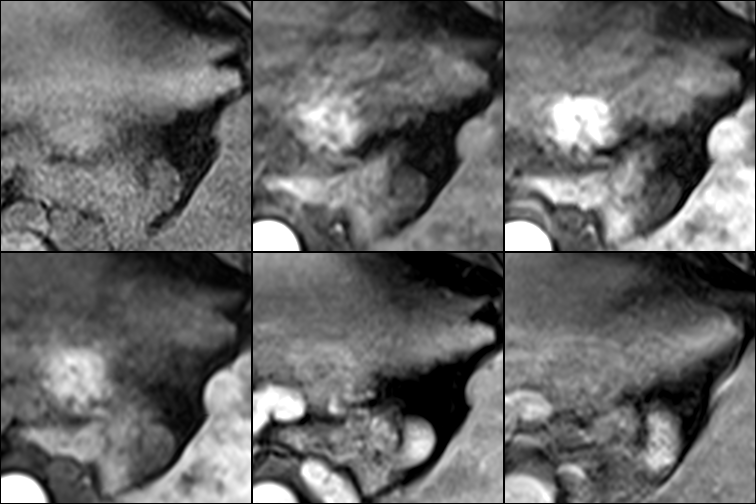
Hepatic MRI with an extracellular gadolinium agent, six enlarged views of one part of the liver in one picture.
Tiles from left to right. Upper row: pre-contrast T1; first of three arterial acquisitions; second of three arterial acquisitions. Lower row: arterial phase, third of three in one breath-hold; portal venous phase; delayed phase.
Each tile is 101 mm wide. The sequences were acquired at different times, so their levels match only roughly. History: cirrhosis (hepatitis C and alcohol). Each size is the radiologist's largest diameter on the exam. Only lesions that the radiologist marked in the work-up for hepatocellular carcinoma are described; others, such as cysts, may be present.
{"findings": "There is a 3.7 cm segment 2 observation. It has nearly the same signal as the liver on pre-contrast T1. It enhances more than the liver in the arterial phase. It is brighter than the liver in the portal venous phase and shows no capsule. It is brighter than the liver in the delayed phase. Washout was recorded for this lesion but is not obvious on these views.",
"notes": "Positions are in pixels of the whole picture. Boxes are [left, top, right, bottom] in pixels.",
"position": "Position of the observation on the third arterial phase tile: [40, 349, 107, 403].", "impression": "Observation of 3.7 cm in segment 2. Major LI-RADS features recorded: arterial phase hyperenhancement and washout. LR-5 (definitely HCC). HCC by imaging criteria."}